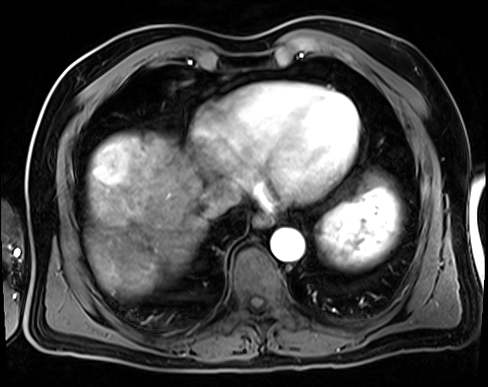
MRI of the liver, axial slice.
Fat-suppressed T1, arterial phase.
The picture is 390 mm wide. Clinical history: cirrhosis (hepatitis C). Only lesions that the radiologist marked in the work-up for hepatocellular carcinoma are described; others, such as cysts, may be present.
- Findings: This image shows a 70 mm segment VIII observation. It shows arterial phase hyperenhancement.
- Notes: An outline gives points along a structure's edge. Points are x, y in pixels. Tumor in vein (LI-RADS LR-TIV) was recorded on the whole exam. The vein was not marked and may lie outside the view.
- Position: The outline of the observation runs through (124, 137) (135, 137) (143, 143) (163, 141) (166, 153) (160, 167) (149, 179) (132, 184) (109, 185) (100, 182) (93, 172) (98, 152) (113, 140).